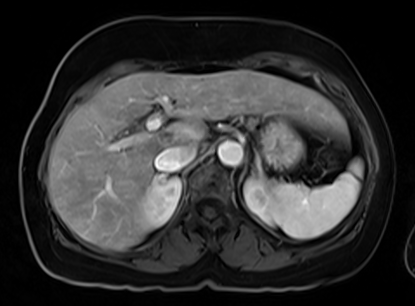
MRI of the liver, transverse image.
Arterial phase T1 with fat suppression.
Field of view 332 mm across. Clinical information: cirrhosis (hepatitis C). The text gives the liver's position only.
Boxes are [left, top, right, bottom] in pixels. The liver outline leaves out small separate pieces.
Bounding box of the liver: [49, 70, 346, 248].